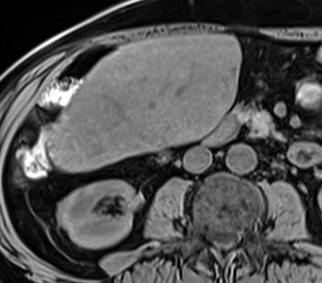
MRI abdomen, liver protocol with gadolinium, four matched axial images.
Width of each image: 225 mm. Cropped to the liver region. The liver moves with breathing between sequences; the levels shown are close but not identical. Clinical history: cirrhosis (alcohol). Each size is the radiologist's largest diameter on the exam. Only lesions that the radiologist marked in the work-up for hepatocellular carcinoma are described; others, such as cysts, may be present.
Image 1: Unenhanced T1 fat-sat.
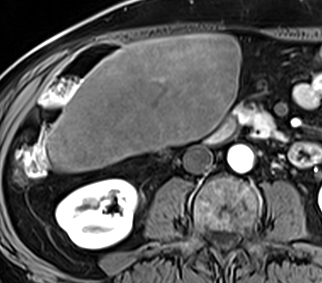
Image 2: T1 fat-sat after contrast, arterial phase.
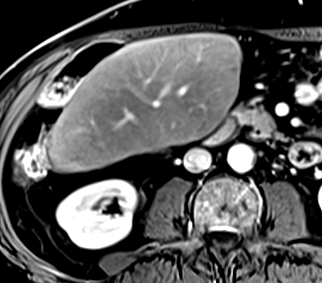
Image 3: T1 fat-sat after contrast, portal venous phase.
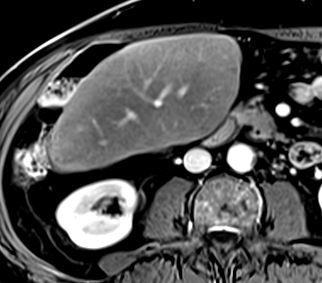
Image 4: Delayed phase T1 with fat suppression.
- Impression: This patient had no HCC.